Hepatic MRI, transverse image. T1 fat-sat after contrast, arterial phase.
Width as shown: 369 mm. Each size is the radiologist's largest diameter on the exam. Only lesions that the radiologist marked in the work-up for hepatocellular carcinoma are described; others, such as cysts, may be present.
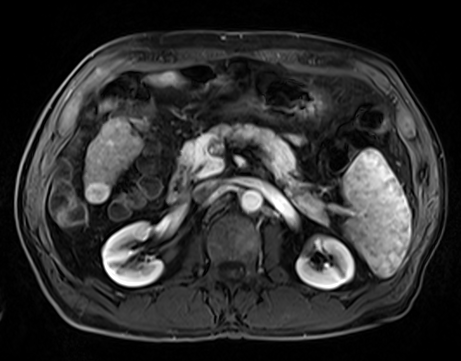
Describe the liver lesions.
This image shows a lesion of 2.3 cm in segment VI. It is hyperenhancing in the arterial phase.
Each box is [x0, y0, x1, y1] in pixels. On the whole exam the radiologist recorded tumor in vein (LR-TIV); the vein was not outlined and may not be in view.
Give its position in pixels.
Position of the lesion: [85, 183, 109, 203].
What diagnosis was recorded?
Recorded as hepatocellular carcinoma.